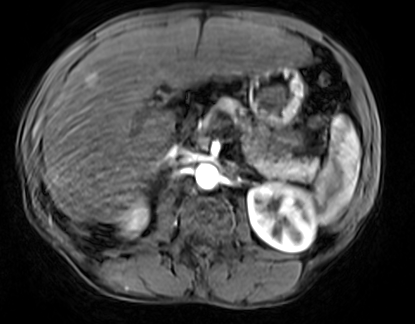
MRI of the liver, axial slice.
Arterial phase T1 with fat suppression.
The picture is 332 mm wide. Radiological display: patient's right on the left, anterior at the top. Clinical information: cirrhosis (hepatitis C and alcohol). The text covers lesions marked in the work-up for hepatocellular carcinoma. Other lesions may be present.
There is a 22 mm segment 5 lesion. It is hyperenhancing in the arterial phase.
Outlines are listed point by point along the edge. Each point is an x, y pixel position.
The outline of the lesion runs through (94, 72) (99, 75) (99, 81) (95, 85) (95, 90) (90, 91) (84, 79) (87, 75) (91, 75). On the whole exam it was read as LI-RADS LR-5. Tissue diagnosis: poorly differentiated HCC.